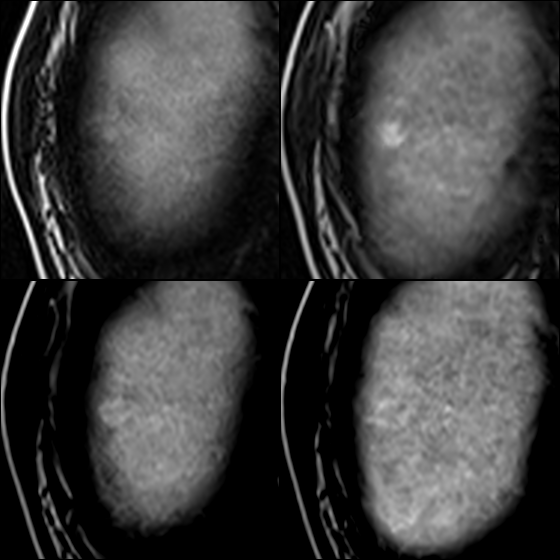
MRI of the liver with gadolinium, four enlarged views of one part of the liver in one picture.
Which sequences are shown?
Top row, left to right: pre-contrast T1; arterial phase. Bottom row: portal venous phase; delayed phase.
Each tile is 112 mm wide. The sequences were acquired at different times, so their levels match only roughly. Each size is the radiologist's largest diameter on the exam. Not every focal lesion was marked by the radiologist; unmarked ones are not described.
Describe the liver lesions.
A 14 mm segment 7 lesion is seen. It enhances more than the liver in the arterial phase. It has nearly the same signal as the liver in the portal venous phase. It is about isointense to the liver in the delayed phase and has an enhancing capsule. Washout was recorded for this lesion and is subtle at most on these views.
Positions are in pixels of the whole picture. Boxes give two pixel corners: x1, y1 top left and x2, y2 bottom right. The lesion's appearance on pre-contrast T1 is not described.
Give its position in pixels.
Position of the lesion on the portal venous phase tile: x1=101 y1=401 x2=121 y2=427. On the arterial phase tile, the lesion lies within x1=382 y1=123 x2=402 y2=146.
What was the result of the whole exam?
Lesion of 14 mm in segment 7. LR-5 (definitely HCC). Diagnosed as hepatocellular carcinoma on imaging.